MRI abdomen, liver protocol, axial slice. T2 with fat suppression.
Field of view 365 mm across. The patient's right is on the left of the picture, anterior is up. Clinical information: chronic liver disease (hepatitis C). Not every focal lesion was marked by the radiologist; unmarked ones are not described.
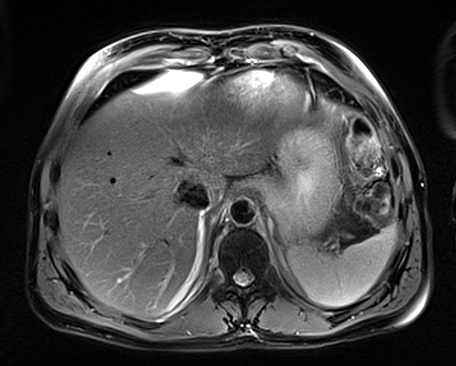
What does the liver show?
No hepatocellular carcinoma was diagnosed in this patient.
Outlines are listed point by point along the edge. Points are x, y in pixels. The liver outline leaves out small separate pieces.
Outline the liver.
The liver's border passes through 204,84 227,84 259,101 292,107 304,112 318,113 323,118 323,123 320,126 312,126 302,121 292,126 281,135 273,148 271,157 261,167 246,172 223,172 223,189 212,202 209,190 205,185 198,181 178,182 174,191 176,201 197,213 195,217 194,256 191,266 175,292 159,310 155,312 136,312 116,306 102,298 85,281 68,253 62,229 61,191 62,178 71,150 82,129 103,109 123,96 184,92.